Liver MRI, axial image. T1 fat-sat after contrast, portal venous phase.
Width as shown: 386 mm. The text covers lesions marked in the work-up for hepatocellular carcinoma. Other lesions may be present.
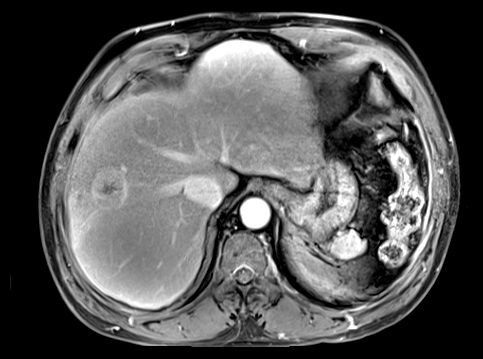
Reading: A 21 mm nodule in segment 8 is seen. It is partly darker than the liver in the portal venous phase (subtle washout) and has an enhancing capsule. This image shows a 37 mm segment 8 mass. It is about isointense to the liver in the portal venous phase and is bordered by an enhancing capsule. Washout in the portal venous phase was recorded for this lesion and is subtle at most on this image.
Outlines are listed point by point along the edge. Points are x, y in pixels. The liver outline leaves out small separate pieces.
Liver outline: 231,42 247,42 265,47 281,58 304,82 312,103 315,133 319,144 319,154 314,172 308,181 300,183 279,173 243,169 226,162 223,159 216,159 215,164 219,168 228,171 236,178 234,184 228,191 209,174 188,174 182,183 182,196 194,205 208,210 208,216 205,220 201,234 198,259 188,281 175,297 159,304 137,303 117,296 101,287 84,269 78,253 75,234 72,229 72,181 83,149 100,121 114,109 133,101 168,101 178,97 185,90 204,56 212,50.